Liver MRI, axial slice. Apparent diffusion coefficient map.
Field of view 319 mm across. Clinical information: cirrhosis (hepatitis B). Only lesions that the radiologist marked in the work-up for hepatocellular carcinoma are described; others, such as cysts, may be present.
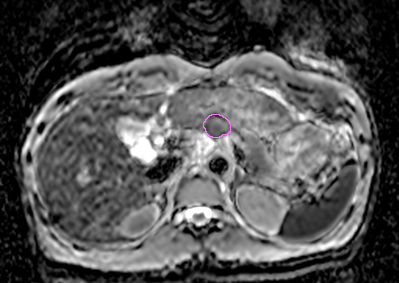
Findings: 18 mm segment 3 lesion. It can be seen on the ADC map.
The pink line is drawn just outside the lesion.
Impression: On the whole exam it was read as LI-RADS LR-5. Tissue diagnosis: moderately differentiated HCC.